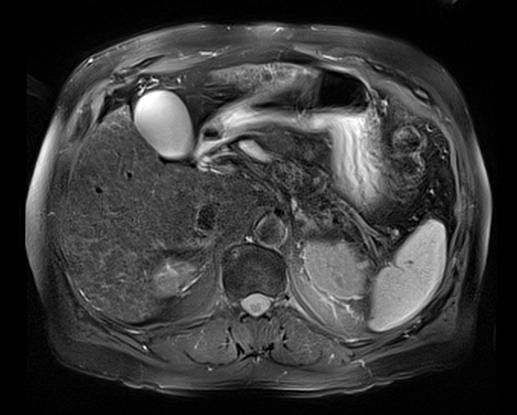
Hepatic MRI, axial slice.
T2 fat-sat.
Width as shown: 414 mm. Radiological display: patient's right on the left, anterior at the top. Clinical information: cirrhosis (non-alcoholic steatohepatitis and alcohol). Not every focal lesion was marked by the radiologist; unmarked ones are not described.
FINDINGS: This image shows a 12 mm nodule in segment 6. It is slightly brighter than the liver on T2.
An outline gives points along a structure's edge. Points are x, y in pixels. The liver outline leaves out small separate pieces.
Liver outline: (123, 105) (128, 110) (128, 125) (142, 141) (149, 146) (152, 154) (162, 166) (178, 166) (181, 169) (187, 169) (207, 178) (240, 178) (250, 186) (251, 194) (253, 196) (253, 207) (248, 218) (239, 226) (227, 231) (219, 229) (216, 221) (216, 212) (213, 211) (210, 206) (204, 203) (201, 204) (199, 214) (196, 217) (193, 227) (201, 235) (210, 236) (212, 241) (210, 243) (189, 244) (187, 246) (164, 249) (154, 259) (149, 269) (146, 282) (148, 284) (149, 293) (160, 302) (160, 306) (156, 310) (140, 316) (124, 314) (111, 310) (88, 290) (63, 238) (63, 220) (65, 218) (66, 205) (71, 195) (72, 183) (77, 169) (103, 121). Another part of it: (275, 62) (295, 64) (311, 70) (304, 74) (289, 75) (270, 84) (264, 84) (256, 87) (237, 86) (230, 80) (213, 73) (224, 70) (228, 67) (267, 66).